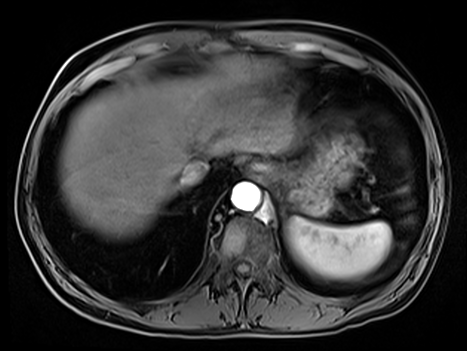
Liver MRI, transverse image.
T1 fat-sat after contrast, arterial phase.
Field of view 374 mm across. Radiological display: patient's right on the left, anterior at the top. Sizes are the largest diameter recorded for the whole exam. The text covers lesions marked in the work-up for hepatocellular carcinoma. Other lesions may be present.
- Impression: No hepatocellular carcinoma was diagnosed in this patient. Background: cirrhosis.